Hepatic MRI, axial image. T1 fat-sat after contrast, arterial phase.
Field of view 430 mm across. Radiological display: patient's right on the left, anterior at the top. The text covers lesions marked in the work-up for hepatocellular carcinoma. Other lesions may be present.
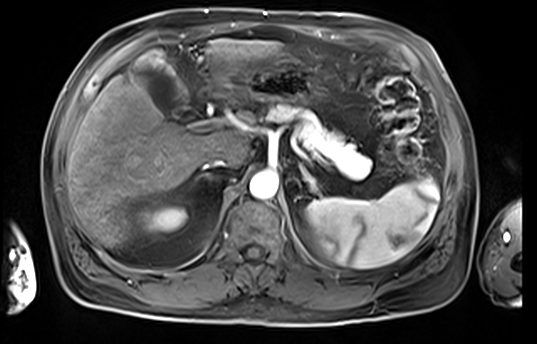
34 mm mass in segment V. It is about isointense to the liver in the arterial phase. Arterial phase hyperenhancement was recorded for this lesion but is not obvious on this image.
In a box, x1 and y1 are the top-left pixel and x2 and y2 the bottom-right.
Bounding box of the mass: x1=126 y1=146 x2=163 y2=180. Reading of the full exam: LI-RADS LR-5. Tissue diagnosis: well differentiated HCC.